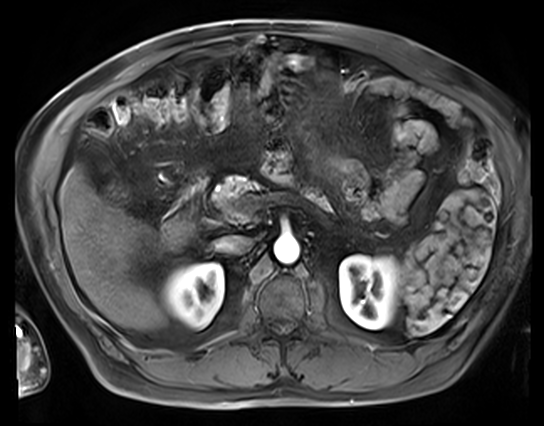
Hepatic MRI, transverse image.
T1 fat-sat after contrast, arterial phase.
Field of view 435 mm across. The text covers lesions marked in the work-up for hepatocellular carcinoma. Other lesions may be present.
{"impression": "No HCC was found on this exam. Known cirrhosis."}